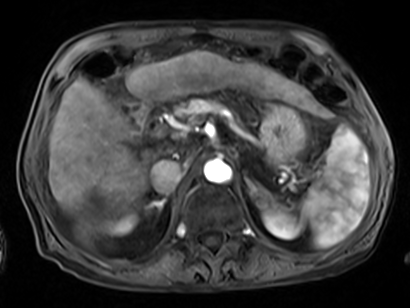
Liver MRI, axial image.
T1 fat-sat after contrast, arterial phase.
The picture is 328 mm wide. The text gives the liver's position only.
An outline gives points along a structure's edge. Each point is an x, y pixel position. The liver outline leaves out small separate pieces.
Liver outline: 81,78 83,78 106,99 111,107 131,126 140,139 132,140 129,138 120,138 115,142 118,145 127,146 139,162 143,160 145,151 149,150 153,153 153,158 144,172 145,187 140,195 140,200 136,208 134,210 121,212 113,226 106,233 96,234 88,239 82,238 76,230 77,223 79,221 79,214 69,211 56,195 51,182 52,163 50,160 50,139 55,130 57,118 62,110 65,95. Another part of it: 199,52 230,64 257,65 273,72 287,82 307,90 312,97 332,115 323,116 312,112 283,97 259,96 247,87 239,84 230,84 196,93 185,92 179,96 167,99 138,95 132,92 127,86 126,82 128,76 142,66 163,64 179,57.